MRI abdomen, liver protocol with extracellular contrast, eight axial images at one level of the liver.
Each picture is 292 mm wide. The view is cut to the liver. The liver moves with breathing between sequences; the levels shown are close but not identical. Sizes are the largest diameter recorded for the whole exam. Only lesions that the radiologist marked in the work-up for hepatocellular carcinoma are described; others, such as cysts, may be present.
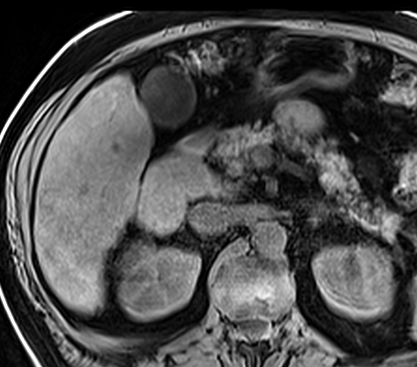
Image 1: Fat-suppressed T1 before contrast. The 12 mm lesion in segment 6 is not visible on pre-contrast T1.
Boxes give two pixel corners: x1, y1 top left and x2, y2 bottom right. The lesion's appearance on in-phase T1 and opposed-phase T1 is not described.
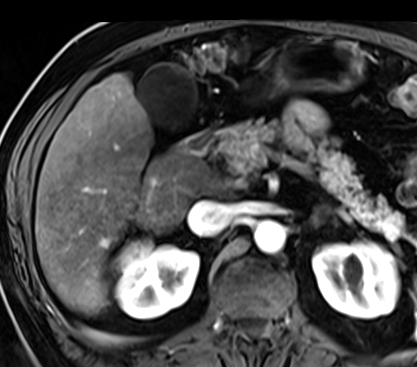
Image 2: T1 fat-sat after contrast, arterial phase. The lesion shows arterial phase hyperenhancement. The lesion lies within x1=100 y1=237 x2=109 y2=248.
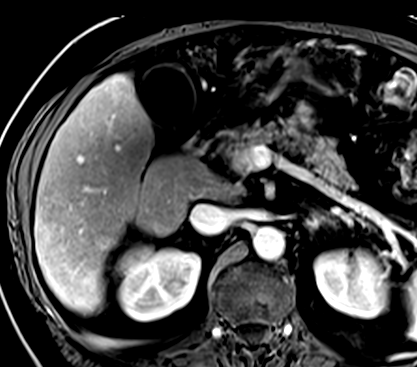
Image 3: Portal venous phase T1 with fat suppression. The lesion has nearly the same signal as the liver in the portal venous phase and shows no capsule. The lesion lies within x1=97 y1=235 x2=109 y2=247.
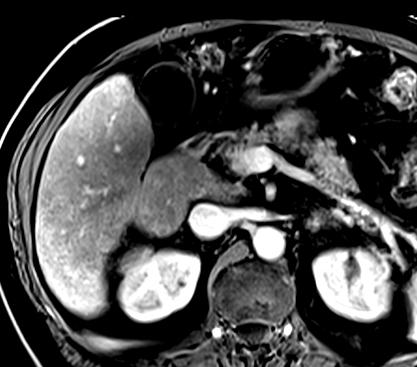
Image 4: Fat-suppressed T1, delayed phase. The lesion has nearly the same signal as the liver in the delayed phase. Position of the lesion: x1=99 y1=237 x2=109 y2=250.
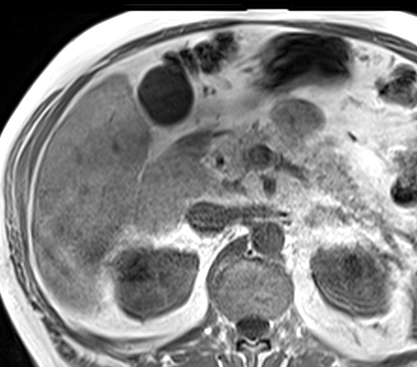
Image 5: In-phase T1.
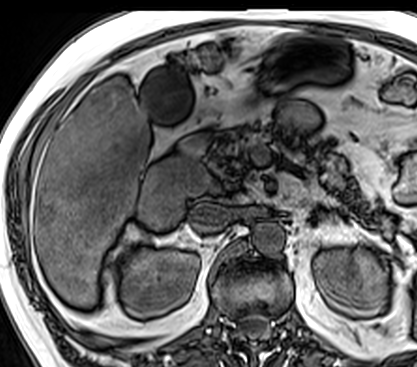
Image 6: T1 out-of-phase.
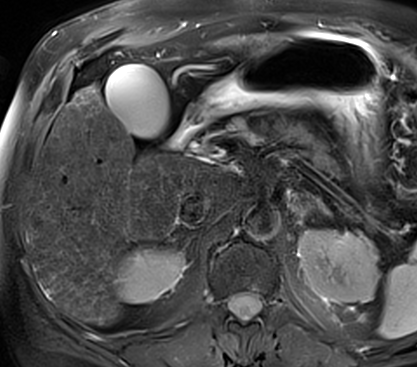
Image 7: T2 fat-sat. The lesion is hyperintense on T2. Bounding box of the lesion: x1=101 y1=250 x2=110 y2=260.
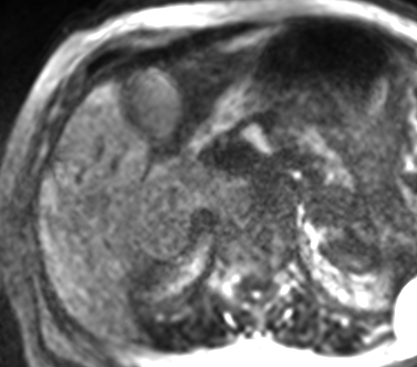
Image 8: Diffusion-weighted, high b-value, b800. The lesion is not visible on high b-value diffusion.
Description: The radiologist also recorded washout, which is at most subtle on these images.
IMPRESSION: Lesion of 12 mm in segment 6. LI-RADS category LR-5 (definitely HCC). Diagnosed as hepatocellular carcinoma on imaging.